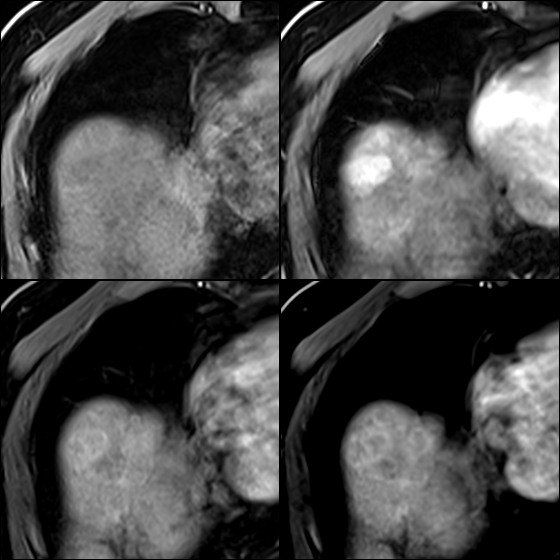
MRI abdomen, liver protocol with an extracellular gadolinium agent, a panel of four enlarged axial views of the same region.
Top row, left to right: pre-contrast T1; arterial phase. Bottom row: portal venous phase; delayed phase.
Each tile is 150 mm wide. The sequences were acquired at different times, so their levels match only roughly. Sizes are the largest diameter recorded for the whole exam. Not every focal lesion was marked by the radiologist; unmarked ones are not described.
FINDINGS: A lesion of 70 mm in segment VIII is seen. It is about isointense to the liver on pre-contrast T1. It shows arterial phase hyperenhancement. It is brighter than the liver in the portal venous phase. It is about isointense to the liver in the delayed phase. An enhancing capsule was recorded for this lesion. Washout was recorded for this lesion and is subtle at most on these views. These views pass off its widest part.
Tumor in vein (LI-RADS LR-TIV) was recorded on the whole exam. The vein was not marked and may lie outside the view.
IMPRESSION: 70 mm segment VIII lesion. Further features on the exam: mosaic architecture, blood products in the lesion and necrosis. Recorded as hepatocellular carcinoma.